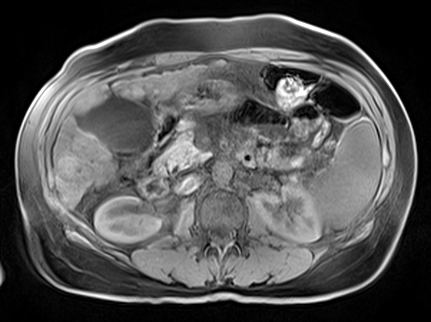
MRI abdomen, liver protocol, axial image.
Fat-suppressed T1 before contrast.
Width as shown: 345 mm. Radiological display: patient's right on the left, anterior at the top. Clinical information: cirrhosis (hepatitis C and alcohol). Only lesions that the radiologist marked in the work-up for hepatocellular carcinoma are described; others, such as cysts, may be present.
21 mm segment 6 lesion. It is brighter than the liver on pre-contrast T1.
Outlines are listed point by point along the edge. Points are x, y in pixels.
The outline of the lesion runs through (64, 159) (70, 159) (75, 164) (75, 172) (69, 178) (64, 176) (59, 170) (59, 164).